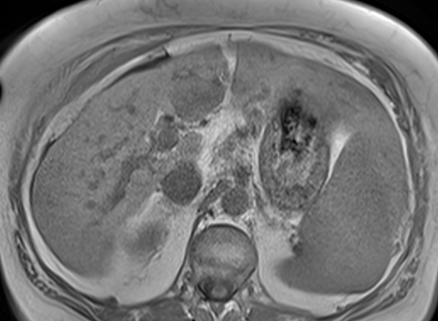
Hepatic MRI with gadolinium, one level of the liver on eight sequences.
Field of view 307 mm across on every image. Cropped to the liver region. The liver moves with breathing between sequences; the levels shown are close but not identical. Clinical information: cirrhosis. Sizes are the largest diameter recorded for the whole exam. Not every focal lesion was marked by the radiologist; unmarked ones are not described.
Image 1 of 8: T1 in-phase.
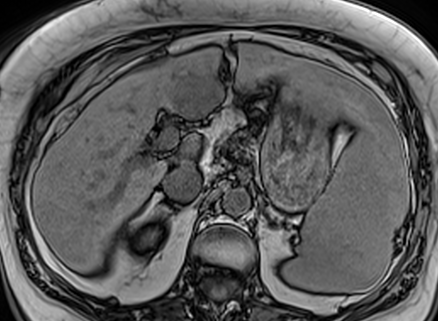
Image 2 of 8: T1 out-of-phase.
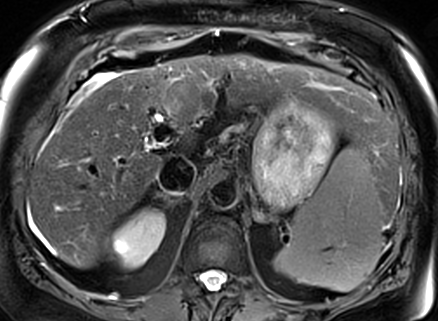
Image 3 of 8: T2 fat-sat. A lesion of 4.4 cm in segment 4 has nearly the same signal as the liver on T2.
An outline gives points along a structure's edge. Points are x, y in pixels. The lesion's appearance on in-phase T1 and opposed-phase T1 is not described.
Outline of the lesion: 176,80 193,82 196,85 209,87 213,90 214,105 211,112 207,114 198,114 189,121 183,121 172,117 165,107 165,96.
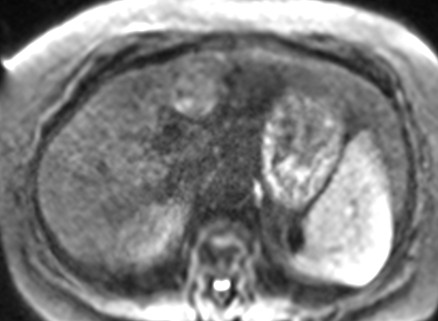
Image 4 of 8: Diffusion-weighted, high b-value (b = 800 s/mm²). The lesion has high signal on high b-value diffusion. The outline of the lesion runs through 182,74 200,74 216,80 226,90 224,99 214,103 199,118 182,113 176,109 171,100 171,90.
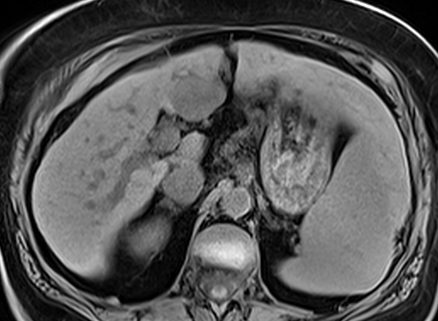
Image 5 of 8: Fat-suppressed T1 before contrast. The lesion has low signal on pre-contrast T1. Outline of the lesion: 191,76 199,77 206,82 220,81 224,85 224,96 222,100 214,110 201,119 188,119 184,117 176,110 172,101 177,84.
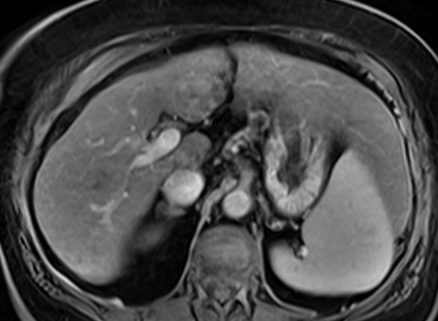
Image 6 of 8: Fat-suppressed T1, arterial phase. The lesion shows arterial phase hyperenhancement. Outline of the lesion: 200,73 215,77 222,85 225,95 222,102 217,104 208,115 198,120 190,120 181,116 174,109 174,88 177,81 182,77.
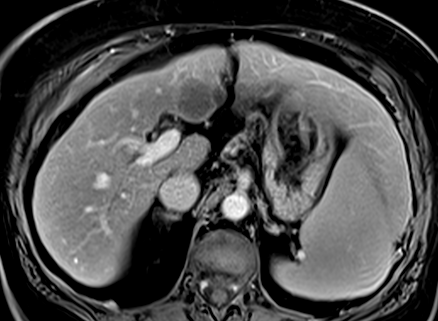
Image 7 of 8: Fat-suppressed T1, portal venous phase. The lesion washes out in the portal venous phase. Outline of the lesion: 188,78 200,78 208,85 220,85 224,91 220,103 210,111 209,116 197,121 188,120 181,116 174,106 179,86.
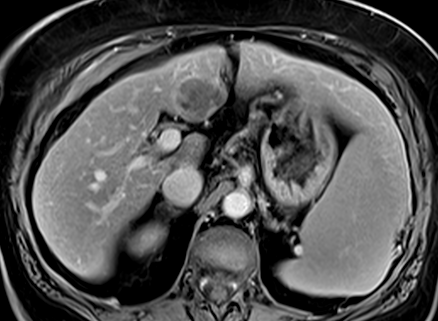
Image 8 of 8: Fat-suppressed T1, delayed phase. The lesion washes out in the delayed phase. Outline of the lesion: 188,77 193,79 205,79 221,86 226,93 224,103 200,119 190,119 181,115 176,108 176,94 184,79.
Findings: The radiologist also recorded an enhancing capsule.
IMPRESSION: 4.4 cm lesion in segment 4. Also recorded: fat in the lesion. LR-5, definitely HCC. Diagnosed as hepatocellular carcinoma on imaging.